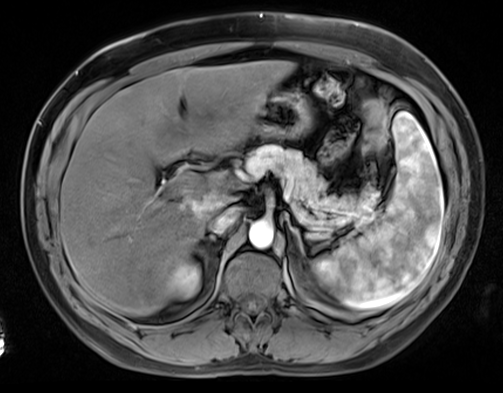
MRI of the liver, axial image.
Arterial phase T1 with fat suppression.
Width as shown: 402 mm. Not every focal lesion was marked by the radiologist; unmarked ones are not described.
This image shows a 70 mm lesion in segment 1. It shows arterial phase hyperenhancement. This slice passes off its center.
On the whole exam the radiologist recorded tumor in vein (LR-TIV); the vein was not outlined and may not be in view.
Recorded diagnosis: HCC.